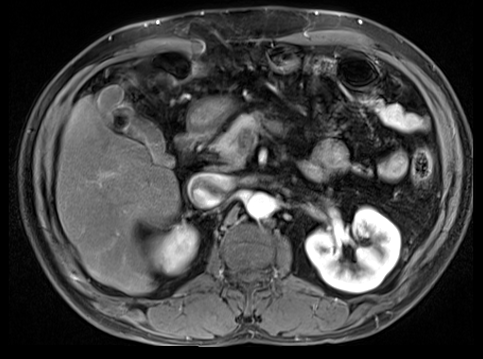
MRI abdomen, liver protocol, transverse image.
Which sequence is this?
T1 fat-sat after contrast, arterial phase.
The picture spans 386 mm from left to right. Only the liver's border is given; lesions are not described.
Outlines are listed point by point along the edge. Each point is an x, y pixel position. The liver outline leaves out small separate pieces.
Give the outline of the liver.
The outline of the liver runs through 83,104 88,104 95,117 115,138 137,147 145,155 147,166 149,168 168,171 171,175 175,196 175,209 172,216 160,221 140,219 133,224 132,228 134,259 149,283 145,290 128,289 96,275 88,267 79,248 72,240 66,222 62,216 59,195 59,174 68,132 79,108.